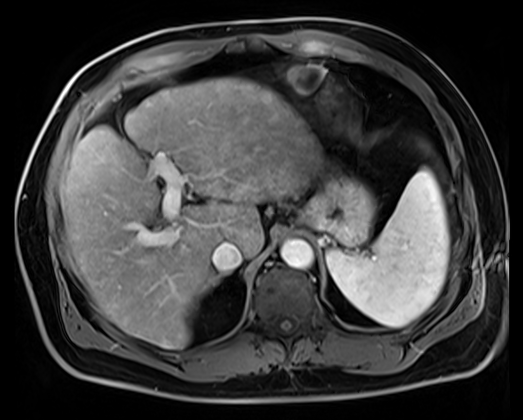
MRI of the liver, axial image.
T1 fat-sat after contrast, arterial phase.
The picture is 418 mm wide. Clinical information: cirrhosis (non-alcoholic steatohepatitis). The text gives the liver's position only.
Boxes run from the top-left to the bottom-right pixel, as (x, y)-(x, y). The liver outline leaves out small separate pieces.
Bounding box of the liver: (71, 88)-(312, 341).